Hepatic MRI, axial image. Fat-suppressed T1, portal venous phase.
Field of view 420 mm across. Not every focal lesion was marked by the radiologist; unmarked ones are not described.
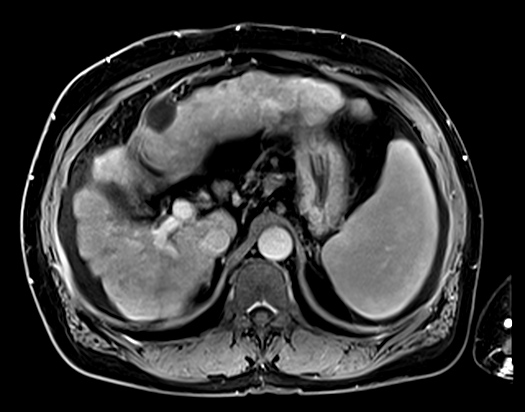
No HCC was found on this exam. Known cirrhosis.